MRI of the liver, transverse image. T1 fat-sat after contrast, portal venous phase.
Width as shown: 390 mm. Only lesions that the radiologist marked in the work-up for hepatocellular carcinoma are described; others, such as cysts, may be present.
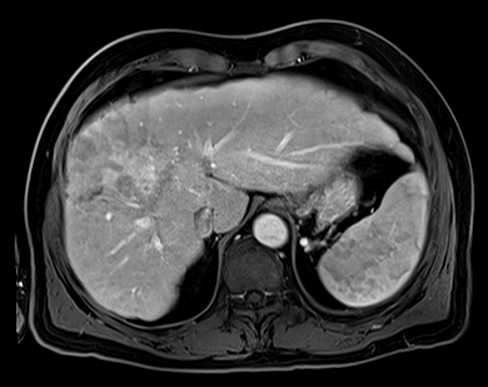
{"findings": "A lesion of 70 mm in segment 8 is seen. It is brighter than the liver in the portal venous phase. It is cut away from its widest part here. An enhancing capsule in the portal venous phase was recorded for this lesion. Washout in the portal venous phase was recorded for this lesion but is not obvious on this image.",
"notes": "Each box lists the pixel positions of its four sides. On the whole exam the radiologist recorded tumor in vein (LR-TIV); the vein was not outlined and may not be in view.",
"position": "Position of the lesion: left=104, top=150, right=156, bottom=204.", "impression": "Recorded as hepatocellular carcinoma."}